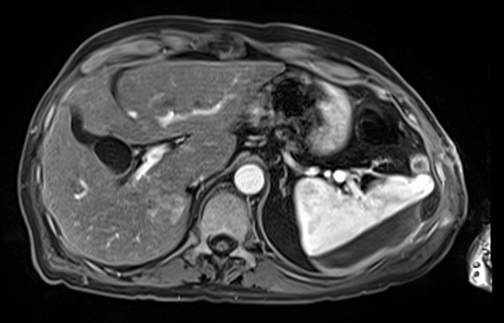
MRI of the liver, axial slice.
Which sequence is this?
Fat-suppressed T1, arterial phase.
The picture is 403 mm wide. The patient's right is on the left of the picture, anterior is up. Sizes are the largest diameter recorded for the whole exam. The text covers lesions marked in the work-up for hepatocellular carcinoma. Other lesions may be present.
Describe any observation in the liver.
3.5 cm lesion in segment 7. It shows arterial phase hyperenhancement.
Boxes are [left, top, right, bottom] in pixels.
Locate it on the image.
Bounding box of the lesion: [146, 191, 187, 225].
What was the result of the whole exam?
With all sequences, the radiologist's category is LI-RADS LR-5. Biopsy: well differentiated hepatocellular carcinoma.